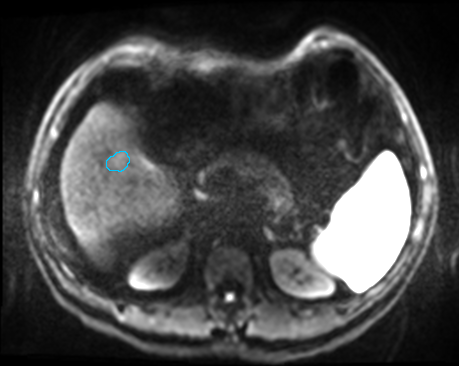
MRI of the liver, axial slice.
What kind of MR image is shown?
Diffusion-weighted, high b-value (b = 800 s/mm²).
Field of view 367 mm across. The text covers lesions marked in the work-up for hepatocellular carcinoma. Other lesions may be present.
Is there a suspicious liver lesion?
18 mm segment 5 observation. It is mildly hyperintense on high b-value diffusion.
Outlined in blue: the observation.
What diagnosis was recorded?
With all sequences, the radiologist's category is LI-RADS LR-5. Diagnosed as hepatocellular carcinoma on imaging.